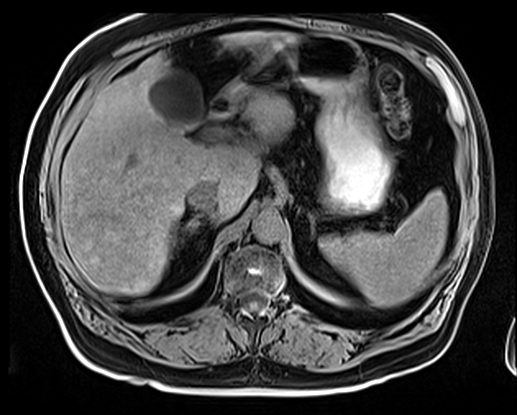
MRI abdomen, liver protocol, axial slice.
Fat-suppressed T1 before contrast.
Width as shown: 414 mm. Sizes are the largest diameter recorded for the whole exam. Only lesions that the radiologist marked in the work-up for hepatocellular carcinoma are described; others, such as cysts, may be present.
{"findings": "This image shows a segment III nodule. It can be seen on pre-contrast T1.",
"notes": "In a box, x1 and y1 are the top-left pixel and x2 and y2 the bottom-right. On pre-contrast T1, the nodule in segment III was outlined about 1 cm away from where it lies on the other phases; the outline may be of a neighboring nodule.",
"position": "Position of the nodule: x1=274 y1=41 x2=281 y2=50."}